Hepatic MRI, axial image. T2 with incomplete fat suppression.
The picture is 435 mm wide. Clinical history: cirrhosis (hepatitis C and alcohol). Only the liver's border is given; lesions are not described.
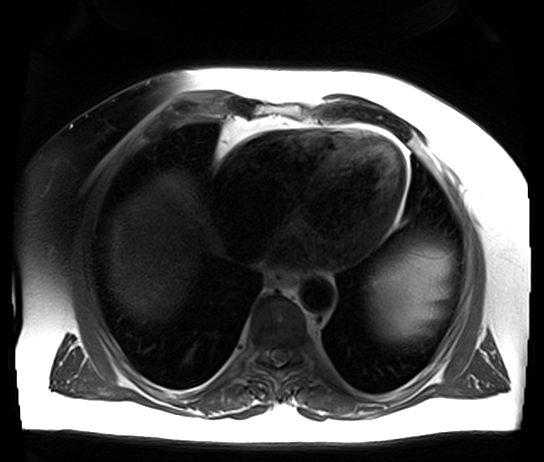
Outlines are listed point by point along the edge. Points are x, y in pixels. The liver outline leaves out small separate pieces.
Liver outline: 171,172 182,172 191,181 192,218 191,225 189,227 189,254 187,256 187,265 184,269 181,284 172,300 157,315 153,317 145,317 125,302 116,284 113,268 113,253 111,251 114,226 116,224 119,211 131,197 139,193 144,188 147,188 160,173.